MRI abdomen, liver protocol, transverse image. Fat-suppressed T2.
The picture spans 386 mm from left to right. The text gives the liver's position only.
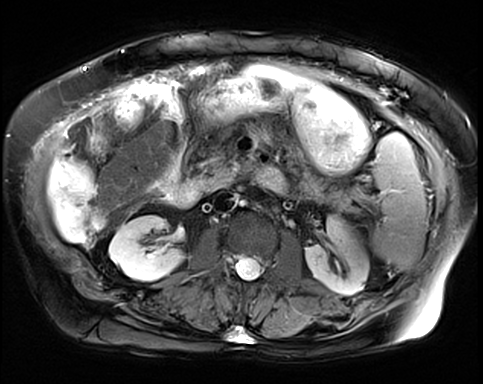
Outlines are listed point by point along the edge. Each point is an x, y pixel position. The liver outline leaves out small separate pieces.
The outline of the liver runs through 163,121 168,121 173,126 172,134 170,136 169,152 160,173 138,192 127,198 122,203 112,207 105,207 100,201 100,196 98,194 100,176 114,158 129,144 135,141 154,124 161,123.